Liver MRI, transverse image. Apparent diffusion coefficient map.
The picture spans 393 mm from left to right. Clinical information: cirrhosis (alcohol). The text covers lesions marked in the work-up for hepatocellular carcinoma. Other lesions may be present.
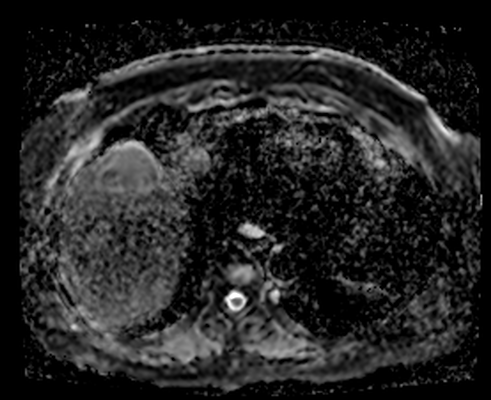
FINDINGS: 57 mm observation in segment 8. It is bright on the ADC map.
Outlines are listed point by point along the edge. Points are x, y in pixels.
Outline of the observation: (128, 141) (135, 141) (157, 161) (159, 182) (151, 193) (101, 193) (92, 182) (92, 177) (98, 164) (108, 152) (122, 146).
Impression: On the whole exam it was read as LR-5 (definitely HCC). Diagnosed as hepatocellular carcinoma on imaging.